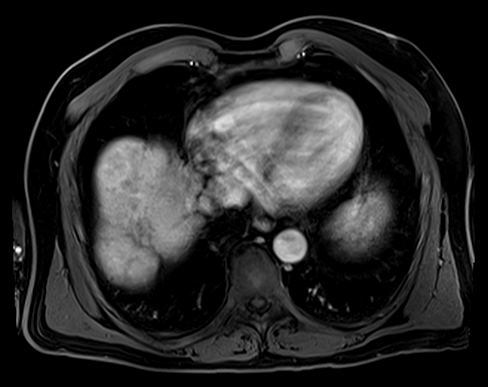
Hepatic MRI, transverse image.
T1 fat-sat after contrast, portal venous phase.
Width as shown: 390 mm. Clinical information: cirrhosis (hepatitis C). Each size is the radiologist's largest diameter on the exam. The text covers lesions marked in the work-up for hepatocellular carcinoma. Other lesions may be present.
7.0 cm segment VIII observation. It is about isointense to the liver in the portal venous phase. An enhancing capsule in the portal venous phase was recorded for this lesion. Washout in the portal venous phase was recorded for this lesion and is subtle at most on this image.
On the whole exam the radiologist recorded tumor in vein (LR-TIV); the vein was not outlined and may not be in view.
Recorded diagnosis: HCC.